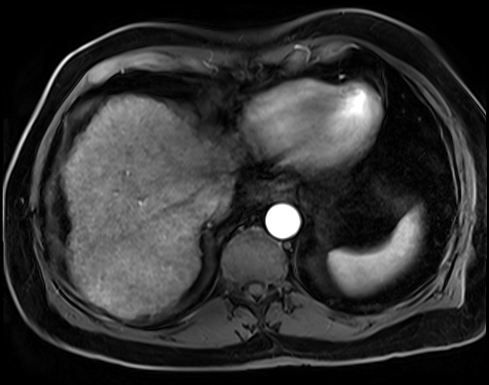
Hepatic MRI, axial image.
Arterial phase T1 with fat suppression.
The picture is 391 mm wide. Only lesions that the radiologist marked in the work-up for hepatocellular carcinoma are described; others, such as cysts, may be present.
FINDINGS: 31 mm segment 4 lesion. It is about isointense to the liver in the arterial phase. This slice passes off its center. The radiologist also recorded arterial phase hyperenhancement, which is hard to see on this image.
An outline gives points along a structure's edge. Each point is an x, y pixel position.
The outline of the lesion runs through 161,145 167,145 173,154 173,165 168,169 162,168 155,159 155,151.
IMPRESSION: With all sequences, the radiologist's category is LI-RADS category LR-5 (definitely HCC). Diagnosed as hepatocellular carcinoma on imaging.